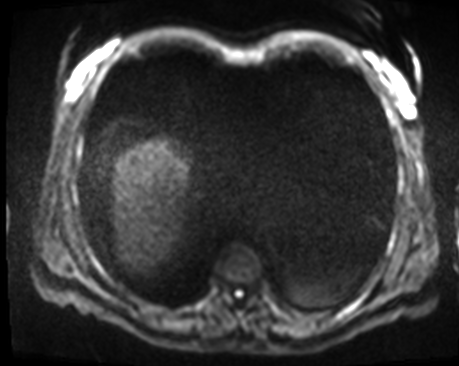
Hepatic MRI, diffusion-weighted, high b-value (b = 800), seven axial slices through the liver from superior to inferior.
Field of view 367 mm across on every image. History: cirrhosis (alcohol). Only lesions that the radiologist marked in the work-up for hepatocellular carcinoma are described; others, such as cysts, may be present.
(1/7)
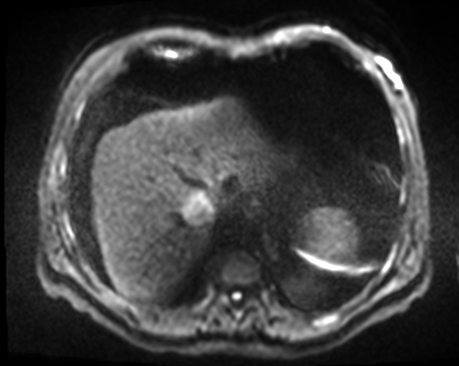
(2/7) A lesion of 28 mm in segment 8 has high signal on high b-value diffusion.
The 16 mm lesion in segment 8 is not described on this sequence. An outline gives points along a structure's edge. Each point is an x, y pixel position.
The outline of the 28 mm lesion in segment 8 runs through (194, 193) (202, 193) (211, 202) (214, 210) (214, 222) (203, 222) (200, 224) (191, 224) (187, 222) (183, 209) (187, 205) (189, 198).
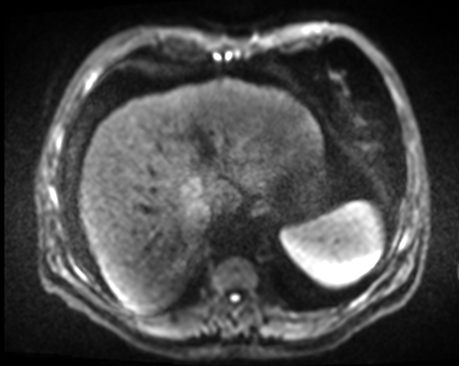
(3/7) A 24 mm lesion in segment 8 has high signal on high b-value diffusion. The outline of the 24 mm lesion in segment 8 runs through (192, 177) (199, 178) (202, 181) (202, 191) (198, 197) (194, 199) (184, 197) (180, 193) (180, 187) (183, 186). The 28 mm lesion in segment 8 is seen again. Outline of the 28 mm lesion in segment 8: (195, 203) (203, 203) (207, 207) (209, 211) (209, 221) (207, 223) (207, 227) (200, 227) (190, 219) (189, 209) (190, 206).
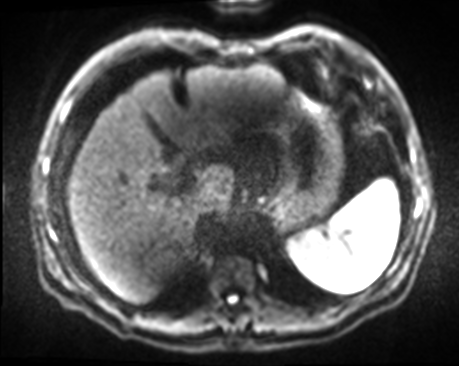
(4/7)
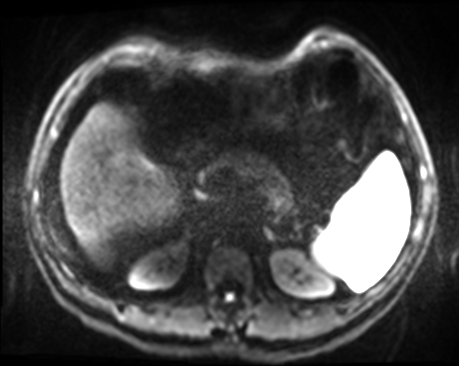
(5/7) An 18 mm lesion in segment 5 is slightly brighter than the liver on high b-value diffusion. Outline of the lesion in segment 5: (120, 154) (124, 154) (126, 158) (124, 165) (120, 168) (110, 167) (109, 161).
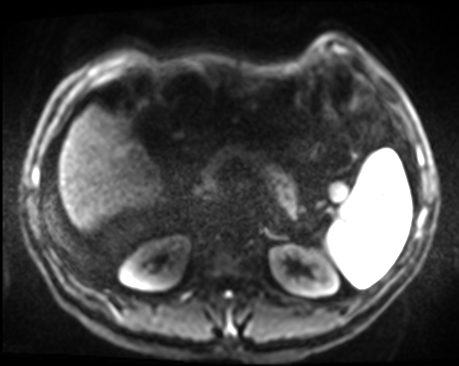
(6/7)
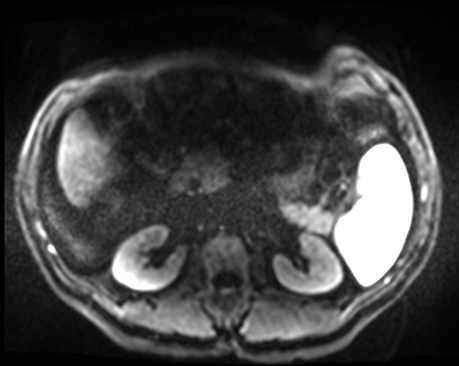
(7/7)
Summary: Marked on the whole exam (four): lesion of 18 mm in segment 5, LR-5, HCC by imaging; 24 mm segment 8 lesion, LR-5, biopsy-proven HCC; 16 mm segment 8 lesion, LR-5, HCC by imaging; lesion of 28 mm in segment 8, LR-5, biopsy-proven HCC. Recorded pattern: multiple tumors; Barcelona criteria: beyond early stage. Background liver as recorded for the exam: moderate cirrhotic distortion, a nodular contour and varices as a sign of portal hypertension.